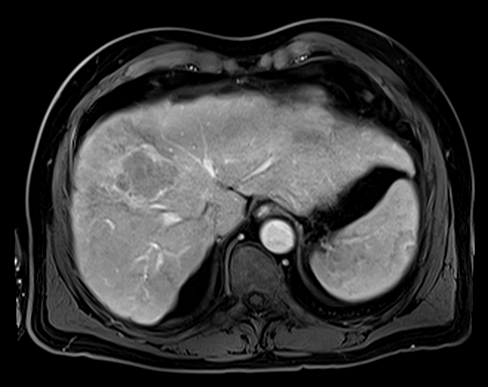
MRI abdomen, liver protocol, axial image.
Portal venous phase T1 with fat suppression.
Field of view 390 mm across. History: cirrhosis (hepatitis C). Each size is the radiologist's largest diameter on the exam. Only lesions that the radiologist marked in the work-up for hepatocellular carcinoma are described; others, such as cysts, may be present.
FINDINGS: There is a 70 mm observation in segment VIII. It is darker than the liver in the portal venous phase (washout) and has an enhancing capsule.
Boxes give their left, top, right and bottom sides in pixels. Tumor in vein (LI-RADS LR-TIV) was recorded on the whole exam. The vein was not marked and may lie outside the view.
Bounding box of the observation: left=116, top=145, right=180, bottom=204.
IMPRESSION: Recorded as hepatocellular carcinoma.